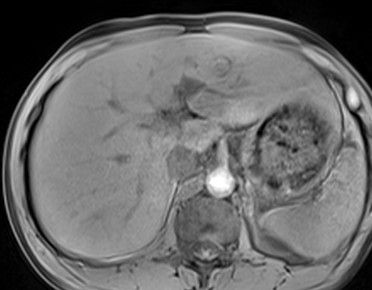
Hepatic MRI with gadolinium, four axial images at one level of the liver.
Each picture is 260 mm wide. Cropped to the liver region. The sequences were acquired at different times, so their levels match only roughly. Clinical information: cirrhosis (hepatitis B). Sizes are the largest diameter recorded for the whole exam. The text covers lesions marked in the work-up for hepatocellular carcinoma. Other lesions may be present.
1. Fat-suppressed T1 before contrast. A lesion of 12 mm in segment 2 is hypointense on pre-contrast T1.
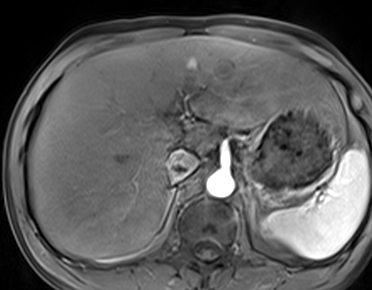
2. Fat-suppressed T1, arterial phase. The 12 mm lesion in segment 2 shows arterial phase hyperenhancement.
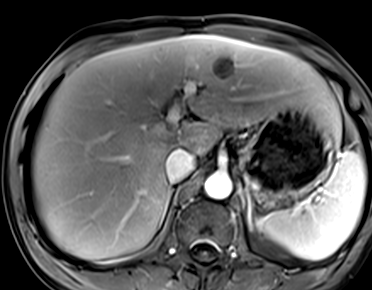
3. Portal venous phase T1 with fat suppression. The 12 mm lesion in segment 2 is about isointense to the liver in the portal venous phase and has no enhancing capsule.
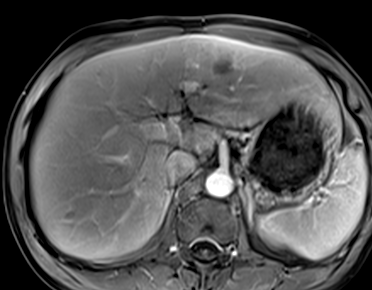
4. T1 fat-sat after contrast, delayed phase. The 12 mm lesion in segment 2 is about isointense to the liver in the delayed phase.
The radiologist also recorded washout, which is at most subtle on these images. Major LI-RADS features recorded: arterial phase hyperenhancement and washout. LI-RADS LR-5. HCC by imaging criteria. Also in view: an 18 mm segment 2 lesion (LR-5, HCC by imaging).